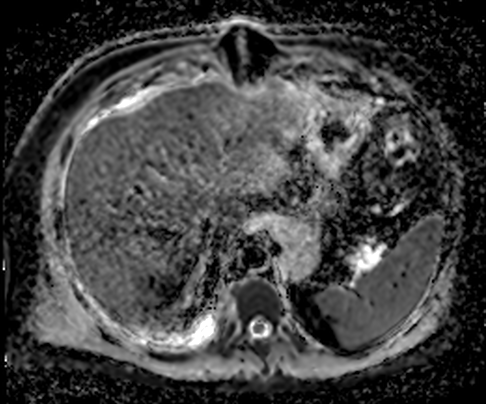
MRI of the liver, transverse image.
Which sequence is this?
Apparent diffusion coefficient map.
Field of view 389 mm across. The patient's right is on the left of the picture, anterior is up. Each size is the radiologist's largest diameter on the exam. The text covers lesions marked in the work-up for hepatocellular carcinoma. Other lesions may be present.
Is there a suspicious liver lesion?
No hepatocellular carcinoma was diagnosed in this patient. Background: cirrhosis.